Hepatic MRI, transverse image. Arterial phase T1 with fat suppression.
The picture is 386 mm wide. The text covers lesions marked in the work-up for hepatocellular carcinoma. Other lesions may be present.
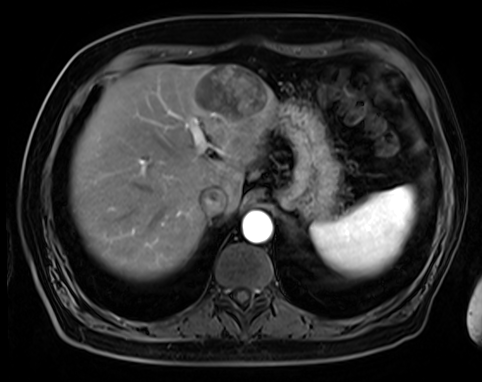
This image shows a lesion of 62 mm in segments II and III. It is darker than the liver in the arterial phase. The radiologist also recorded arterial phase hyperenhancement, which is hard to see on this image.
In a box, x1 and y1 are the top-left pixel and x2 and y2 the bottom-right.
Bounding box of the lesion: x1=194 y1=64 x2=267 y2=120. Reading of the full exam: LR-5, definitely HCC. HCC by imaging criteria.